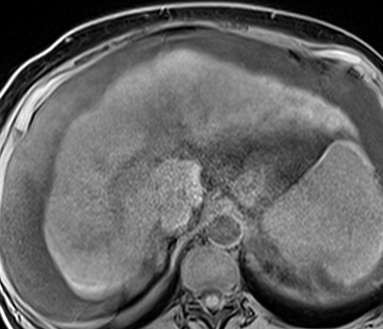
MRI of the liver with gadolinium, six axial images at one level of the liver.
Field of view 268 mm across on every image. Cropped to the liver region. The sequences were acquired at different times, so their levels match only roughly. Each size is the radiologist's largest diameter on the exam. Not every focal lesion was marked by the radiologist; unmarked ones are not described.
Image 1 of 6: Pre-contrast T1 with fat suppression. The lesion of 15 mm in segment 6 has no correlate on pre-contrast T1.
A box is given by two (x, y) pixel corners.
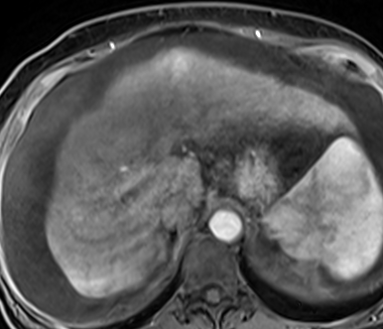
Image 2 of 6: Fat-suppressed T1, arterial phase. The lesion in segment 6 shows arterial phase hyperenhancement. Bounding box of the lesion in segment 6: (72, 209)-(80, 219).
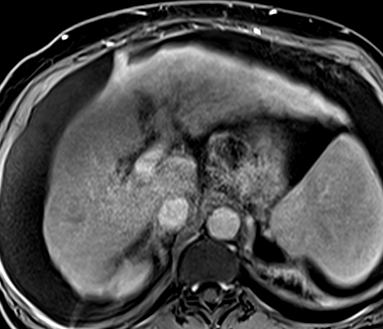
Image 3 of 6: T1 fat-sat after contrast, portal venous phase. The lesion in segment 6 washes out in the portal venous phase and shows no capsule. The lesion in segment 6 lies within (74, 209)-(85, 221).
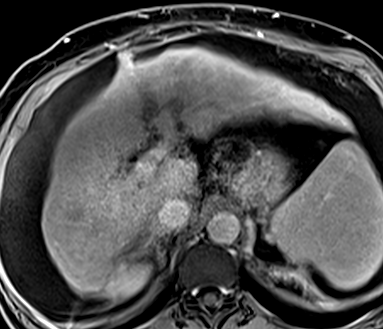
Image 4 of 6: Fat-suppressed T1, delayed phase. The lesion in segment 6 shows washout in the delayed phase. The lesion in segment 6 lies within (67, 205)-(83, 219).
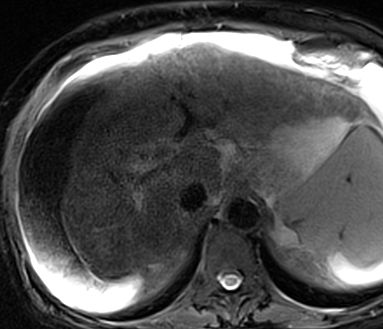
Image 5 of 6: Fat-suppressed T2. The lesion in segment 6 cannot be told from the liver on T2.
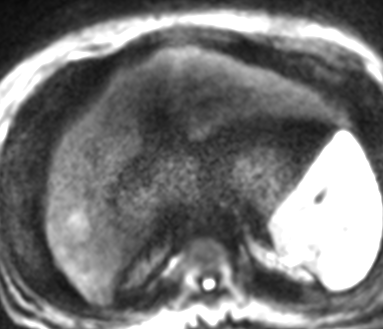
Image 6 of 6: Diffusion-weighted, high b-value (b = 800 s/mm²). The lesion in segment 6 is hyperintense on high b-value diffusion. Bounding box of the lesion in segment 6: (68, 213)-(89, 237).
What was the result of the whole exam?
15 mm segment 6 lesion. LR-5 (definitely HCC). HCC by imaging criteria. Another marked finding is an 18 mm segment 3 lesion (LR-5, HCC by imaging).